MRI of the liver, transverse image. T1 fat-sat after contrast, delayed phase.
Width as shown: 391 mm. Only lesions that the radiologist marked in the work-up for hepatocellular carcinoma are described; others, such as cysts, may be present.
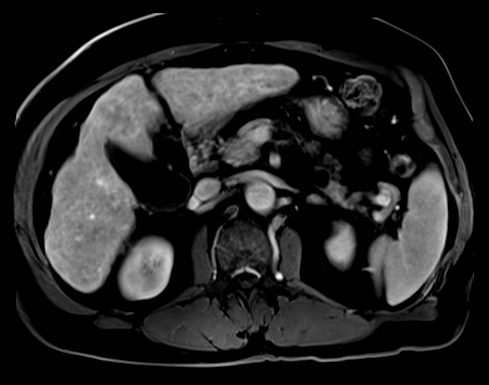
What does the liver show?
There is a 45 mm observation in segment IV. It shows washout in the delayed phase.
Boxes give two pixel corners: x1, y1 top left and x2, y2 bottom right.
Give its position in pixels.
The observation lies within x1=96 y1=102 x2=137 y2=135.